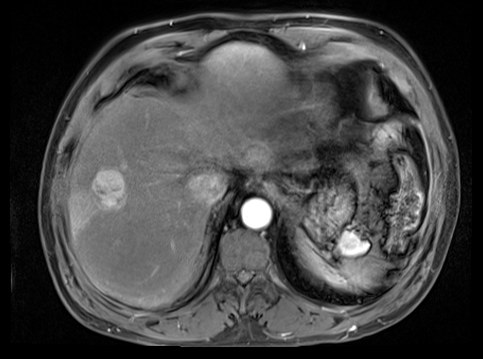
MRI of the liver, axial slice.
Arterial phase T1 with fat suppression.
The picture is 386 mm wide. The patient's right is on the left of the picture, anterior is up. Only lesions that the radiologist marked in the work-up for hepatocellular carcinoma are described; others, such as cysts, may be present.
FINDINGS: A lesion of 21 mm in segment VIII is seen. It shows arterial phase hyperenhancement. This slice passes off its center. This image shows a lesion of 37 mm in segment VIII. It enhances more than the liver in the arterial phase.
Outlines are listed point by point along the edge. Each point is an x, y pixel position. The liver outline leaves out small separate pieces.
Outline of the 21 mm lesion in segment VIII: (85, 191) (88, 196) (87, 204) (84, 206) (77, 206) (75, 204) (76, 196). Outline of the 37 mm lesion in segment VIII: (109, 170) (118, 172) (121, 175) (124, 184) (123, 197) (118, 201) (119, 203) (115, 205) (101, 204) (101, 201) (93, 189) (93, 183) (97, 174) (100, 171).
The outline of the liver runs through (231, 46) (250, 46) (262, 49) (279, 65) (282, 74) (282, 83) (277, 113) (276, 136) (258, 153) (243, 164) (229, 168) (219, 166) (217, 169) (202, 167) (190, 172) (185, 178) (184, 188) (187, 195) (193, 200) (200, 201) (203, 204) (202, 240) (198, 256) (190, 272) (174, 292) (160, 300) (146, 300) (114, 291) (92, 271) (80, 254) (73, 236) (73, 191) (75, 188) (79, 157) (85, 141) (101, 119) (117, 104) (129, 97) (135, 95) (156, 95) (176, 102) (192, 102) (199, 93) (209, 60) (218, 51).